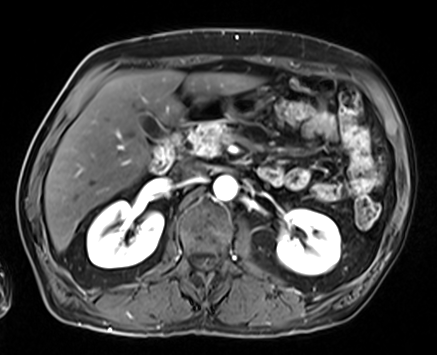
MRI abdomen, liver protocol, axial image.
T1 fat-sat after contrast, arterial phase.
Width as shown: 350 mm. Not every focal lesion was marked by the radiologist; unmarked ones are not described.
- Impression: No HCC was found on this exam. Chronic liver disease without cirrhosis.
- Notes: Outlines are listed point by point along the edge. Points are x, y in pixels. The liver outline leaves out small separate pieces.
The liver's border passes through 153,72 177,73 182,74 185,78 194,75 236,75 245,76 258,81 252,86 236,89 228,93 216,92 201,96 189,93 185,87 186,79 183,78 170,91 170,97 182,112 182,115 177,120 162,120 152,108 137,109 134,112 134,119 147,150 142,170 128,183 91,206 78,220 64,247 60,250 57,247 50,225 48,211 46,208 46,195 52,169 65,139 87,109 112,83 126,75.